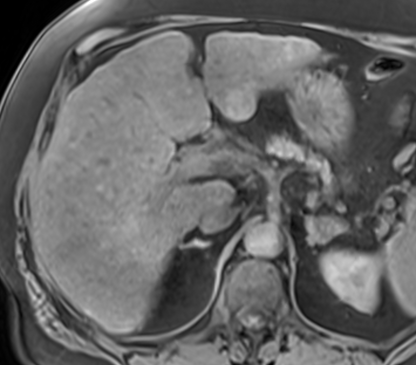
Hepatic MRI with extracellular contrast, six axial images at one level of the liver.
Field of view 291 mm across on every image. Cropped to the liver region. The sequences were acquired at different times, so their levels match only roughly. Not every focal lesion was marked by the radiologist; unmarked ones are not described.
Image 1 of 6: Pre-contrast T1 with fat suppression. A lesion of 25 mm in segment III has high signal on pre-contrast T1.
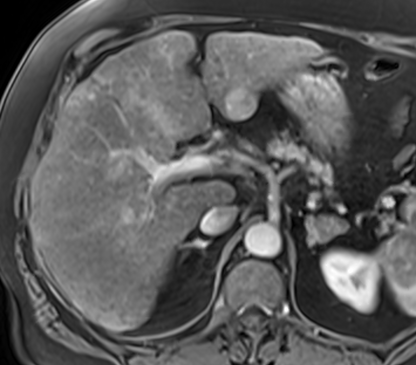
Image 2 of 6: T1 fat-sat after contrast, arterial phase. The lesion in segment III is hyperintense in the arterial phase.
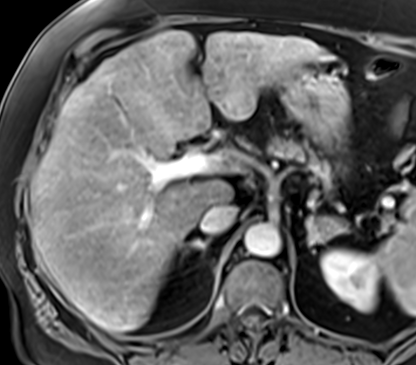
Image 3 of 6: Portal venous phase T1 with fat suppression. The lesion in segment III has nearly the same signal as the liver in the portal venous phase.
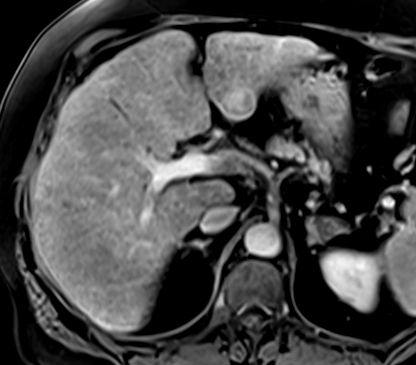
Image 4 of 6: Delayed phase T1 with fat suppression. The lesion in segment III is brighter than the liver in the delayed phase and is bordered by an enhancing capsule.
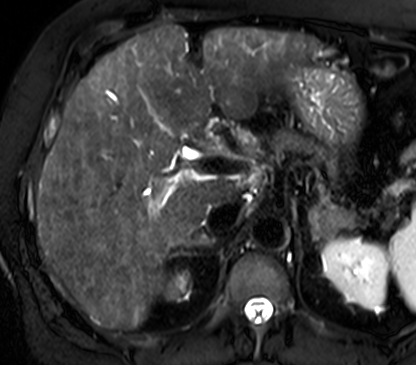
Image 5 of 6: T2 with fat suppression. The lesion in segment III is about isointense to the liver on T2.
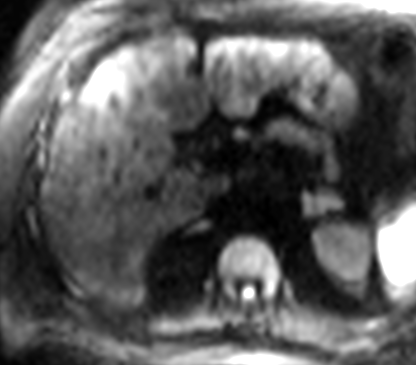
Image 6 of 6: Diffusion-weighted, high b-value (b = 800). The lesion in segment III is mildly hyperintense on high b-value diffusion.
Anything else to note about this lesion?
The radiologist also recorded washout, which is at most subtle on these images.
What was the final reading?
25 mm lesion in segment III. Further features on the exam: fat in the lesion. LR-5 (definitely HCC). Diagnosed as hepatocellular carcinoma on imaging. Also in view: a 17 mm segment VI lesion (LR-5, HCC by imaging).